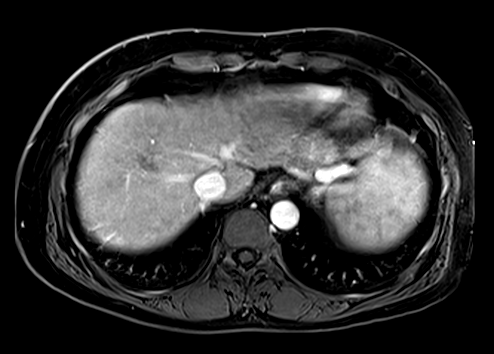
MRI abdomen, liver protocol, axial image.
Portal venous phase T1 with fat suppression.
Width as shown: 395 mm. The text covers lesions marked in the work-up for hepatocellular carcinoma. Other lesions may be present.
- Findings: This image shows a 37 mm segment II lesion. It is about isointense to the liver in the portal venous phase and shows no capsule. Washout in the portal venous phase was recorded for this lesion and is subtle at most on this image.
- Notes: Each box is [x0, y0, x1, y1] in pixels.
- Position: Position of the lesion: [286, 135, 328, 168].
- Impression: With all sequences, the radiologist's category is LR-5, definitely HCC. HCC by imaging criteria.